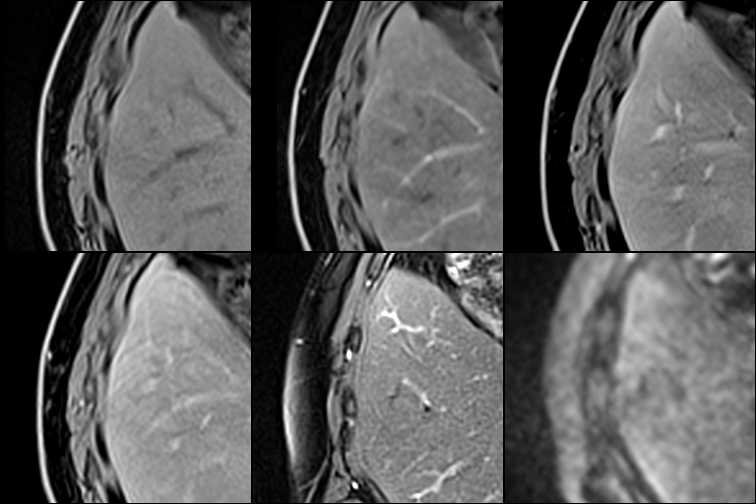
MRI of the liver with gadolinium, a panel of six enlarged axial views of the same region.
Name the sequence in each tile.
Tiles from left to right. Upper row: pre-contrast T1; arterial phase; portal venous phase. Lower row: delayed phase; fat-suppressed T2; high-b DWI.
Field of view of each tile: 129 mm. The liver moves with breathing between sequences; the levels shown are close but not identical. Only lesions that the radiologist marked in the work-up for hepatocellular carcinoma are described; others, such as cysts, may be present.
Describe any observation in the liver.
No hepatocellular carcinoma was diagnosed in this patient. Chronic liver disease without cirrhosis.